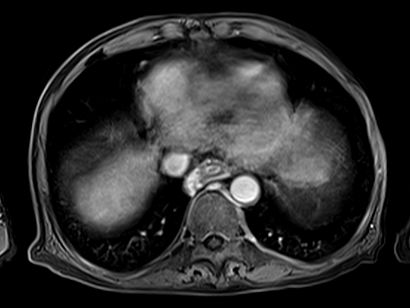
MRI abdomen, liver protocol, fat-suppressed T1, delayed phase, series of seven axial images through the liver, cranial to caudal.
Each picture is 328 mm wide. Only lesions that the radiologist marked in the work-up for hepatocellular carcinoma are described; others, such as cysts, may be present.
Image 1
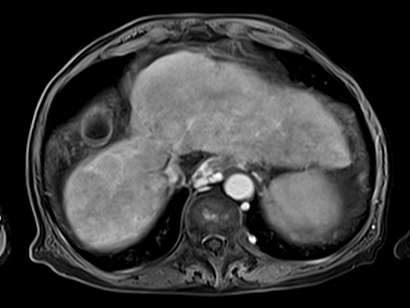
Image 2
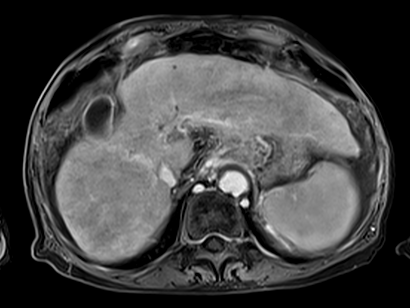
Image 3
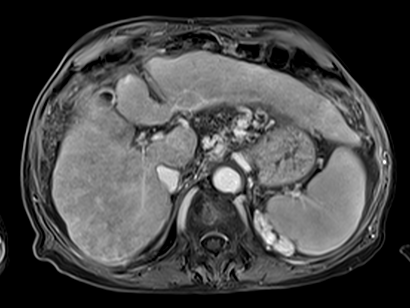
Image 4: A 1.3 cm segment VII nodule shows subtle washout in the delayed phase.
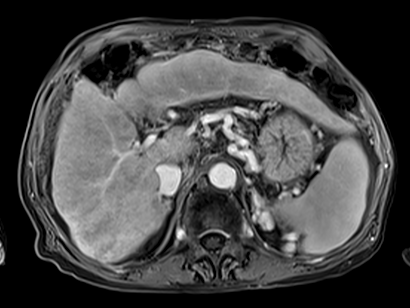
Image 5
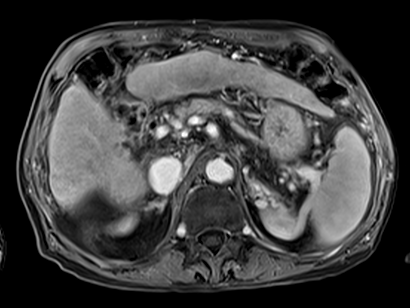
Image 6
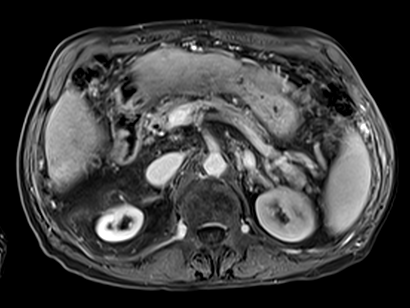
Image 7
Marked on the whole exam (one): 1.3 cm nodule in segment VII, LR-5, biopsy-proven HCC. Recorded pattern: single tumor; Barcelona criteria: very early stage. The liver is cirrhotic. Background liver as recorded for the exam: extensive cirrhotic distortion, a nodular contour and varices as a sign of portal hypertension.